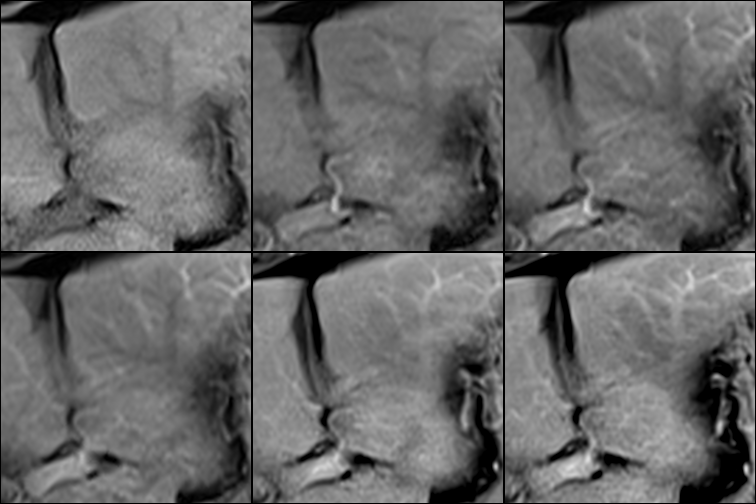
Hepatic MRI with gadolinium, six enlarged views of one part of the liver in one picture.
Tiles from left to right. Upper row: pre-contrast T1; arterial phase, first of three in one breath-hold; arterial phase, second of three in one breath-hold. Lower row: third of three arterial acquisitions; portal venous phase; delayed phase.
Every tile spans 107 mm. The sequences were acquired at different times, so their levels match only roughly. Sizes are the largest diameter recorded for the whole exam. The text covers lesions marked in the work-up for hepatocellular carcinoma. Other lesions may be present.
Summary: No hepatocellular carcinoma was diagnosed in this patient. Background: cirrhosis.